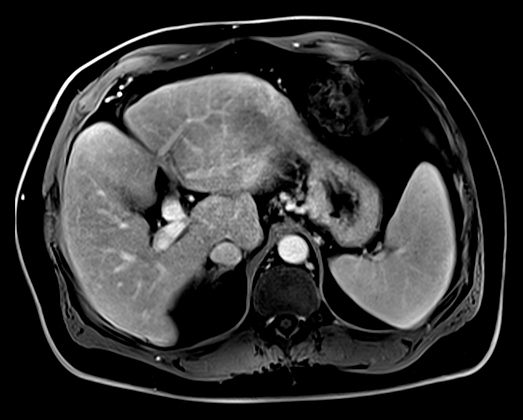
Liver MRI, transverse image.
T1 fat-sat after contrast, delayed phase.
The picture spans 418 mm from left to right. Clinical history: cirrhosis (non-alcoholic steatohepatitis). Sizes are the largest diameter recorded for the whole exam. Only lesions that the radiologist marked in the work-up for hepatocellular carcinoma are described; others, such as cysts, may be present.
Findings: Lesion of 3.2 cm in segment 4. It is partly darker than the liver in the delayed phase (subtle washout). It is cut away from its widest part here. An enhancing capsule in the delayed phase was recorded for this lesion.
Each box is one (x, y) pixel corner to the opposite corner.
The lesion lies within (105, 152) to (126, 172).
Summary: With all sequences, the radiologist's category is LR-5, definitely HCC. HCC by imaging criteria.